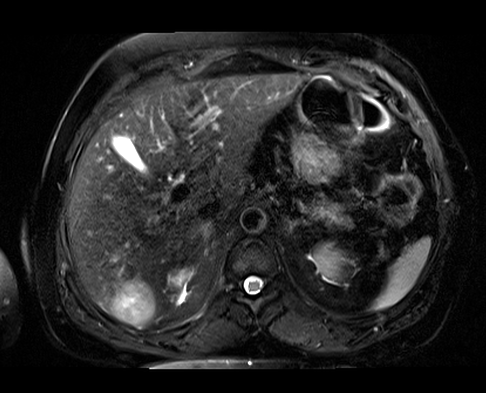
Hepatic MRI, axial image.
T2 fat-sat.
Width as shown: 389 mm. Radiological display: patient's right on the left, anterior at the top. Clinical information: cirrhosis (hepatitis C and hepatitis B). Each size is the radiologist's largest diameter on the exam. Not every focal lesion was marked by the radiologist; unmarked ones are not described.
- Findings: This image shows a lesion of 50 mm in segments 6 and 7. It is hyperintense on T2.
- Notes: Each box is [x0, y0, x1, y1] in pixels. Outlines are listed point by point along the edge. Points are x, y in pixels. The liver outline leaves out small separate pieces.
- Position: Bounding box of the lesion: [112, 280, 154, 325].
Liver outline: 277,75 305,75 289,99 262,123 256,132 245,161 241,205 231,216 217,215 218,210 222,206 220,201 206,202 199,208 197,215 208,221 208,232 194,258 182,265 173,267 163,276 163,292 166,299 166,313 163,319 153,324 137,324 101,305 76,263 68,221 69,195 71,193 76,174 95,136 110,120 123,111 137,102 163,91 204,82 240,79 242,77.